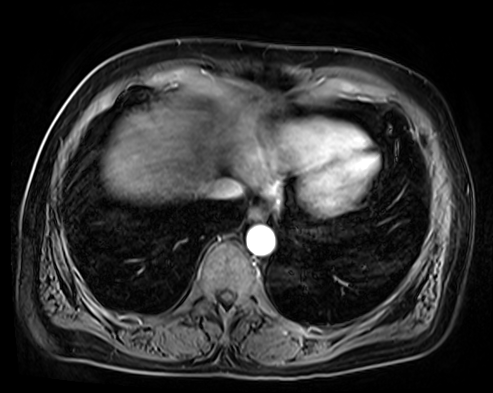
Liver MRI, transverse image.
Fat-suppressed T1, arterial phase.
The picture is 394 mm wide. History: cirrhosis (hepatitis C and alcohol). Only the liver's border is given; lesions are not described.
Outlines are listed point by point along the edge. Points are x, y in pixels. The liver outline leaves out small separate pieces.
The outline of the liver runs through 195,95 242,96 251,101 255,106 241,128 220,143 211,153 202,175 196,185 187,193 180,197 135,197 117,191 107,179 107,167 114,140 121,127 126,122 147,113 158,106.